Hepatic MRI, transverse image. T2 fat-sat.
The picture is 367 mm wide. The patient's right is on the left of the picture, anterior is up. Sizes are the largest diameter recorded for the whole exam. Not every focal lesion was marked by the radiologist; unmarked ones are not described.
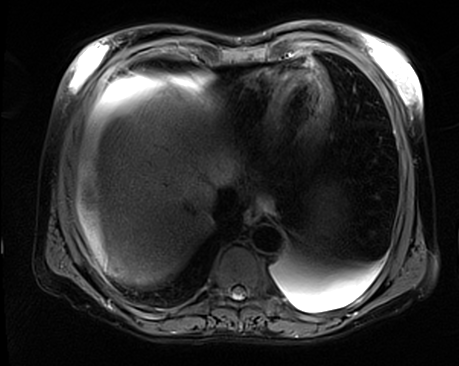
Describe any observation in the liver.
Observation of 28 mm in segment 8. It is slightly brighter than the liver on T2. This slice passes off its center.
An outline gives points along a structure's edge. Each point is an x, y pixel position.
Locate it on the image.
The outline of the observation runs through (194, 185) (205, 185) (210, 188) (212, 192) (212, 199) (209, 204) (201, 204) (199, 206) (195, 206) (190, 202) (187, 196) (187, 192).
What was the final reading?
On the whole exam it was read as LI-RADS LR-5. Tissue diagnosis: HCC.